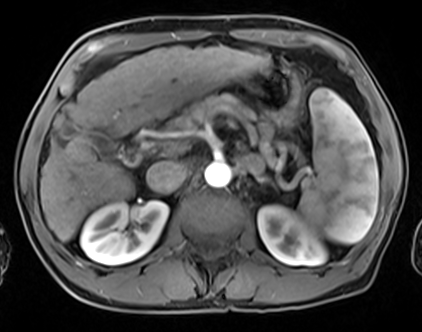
Hepatic MRI, axial slice.
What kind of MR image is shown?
Arterial phase T1 with fat suppression.
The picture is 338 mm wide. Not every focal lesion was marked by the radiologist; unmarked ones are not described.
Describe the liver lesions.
A 2.9 cm segment V lesion is seen. It is hyperintense in the arterial phase.